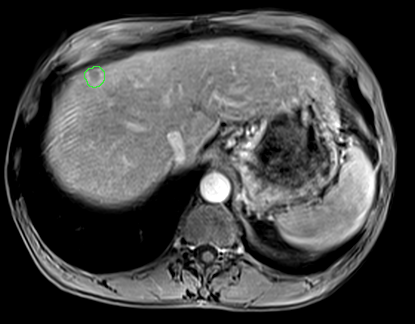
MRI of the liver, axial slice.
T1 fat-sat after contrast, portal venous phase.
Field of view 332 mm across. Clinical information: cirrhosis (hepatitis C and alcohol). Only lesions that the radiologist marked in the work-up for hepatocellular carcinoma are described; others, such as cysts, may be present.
Description: This image shows a lesion of 17 mm in segment VIII. It is darker than the liver in the portal venous phase (washout) and has an enhancing capsule.
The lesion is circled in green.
Summary: With all sequences, the radiologist's category is LR-5, definitely HCC. Diagnosed as hepatocellular carcinoma on imaging.